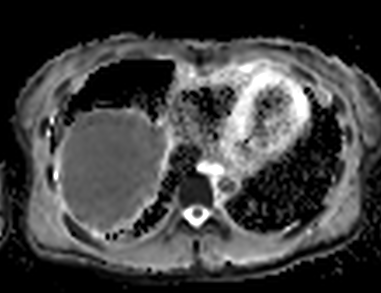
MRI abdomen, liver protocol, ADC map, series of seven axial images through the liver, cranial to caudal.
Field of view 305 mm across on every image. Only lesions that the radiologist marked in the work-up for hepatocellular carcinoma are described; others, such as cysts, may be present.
Image 1
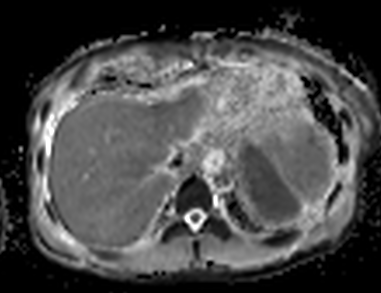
Image 2
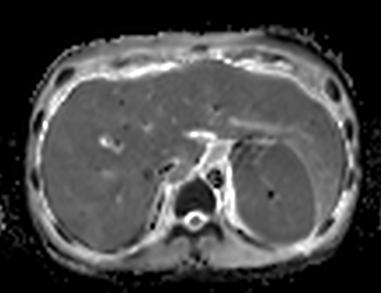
Image 3
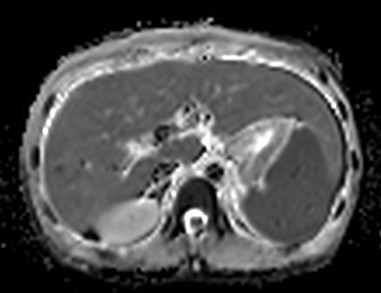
Image 4
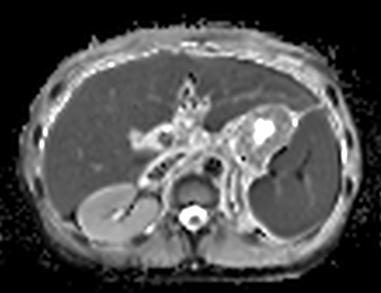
Image 5
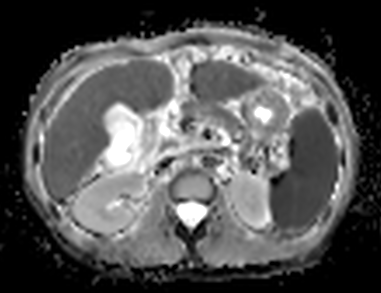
Image 6
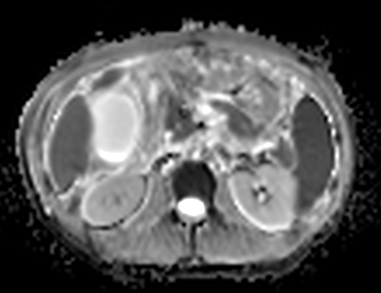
Image 7
No HCC was found on this exam. Background: cirrhosis.